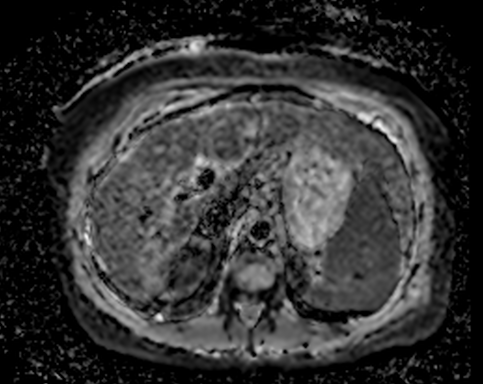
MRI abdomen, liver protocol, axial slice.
ADC map.
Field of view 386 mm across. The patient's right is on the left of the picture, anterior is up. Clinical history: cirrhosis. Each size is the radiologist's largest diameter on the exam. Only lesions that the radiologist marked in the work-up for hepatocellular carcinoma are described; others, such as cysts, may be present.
44 mm lesion in segment 4. It has a lower ADC than the liver. On the whole exam it was read as LI-RADS category LR-5 (definitely HCC). HCC by imaging criteria.